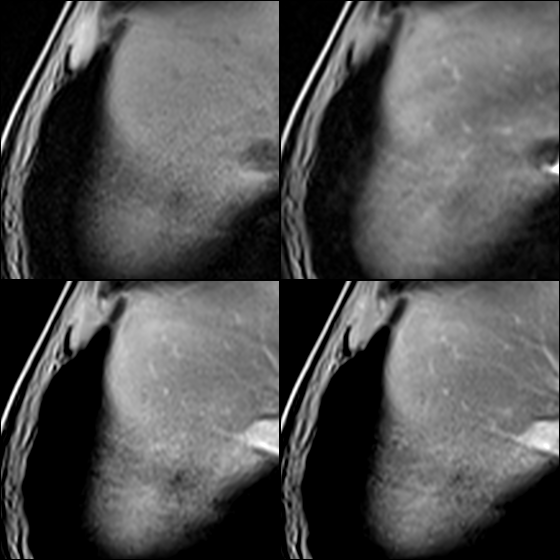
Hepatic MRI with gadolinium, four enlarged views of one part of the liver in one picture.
Tiles from left to right. Upper row: pre-contrast T1; arterial phase. Lower row: portal venous phase; delayed phase.
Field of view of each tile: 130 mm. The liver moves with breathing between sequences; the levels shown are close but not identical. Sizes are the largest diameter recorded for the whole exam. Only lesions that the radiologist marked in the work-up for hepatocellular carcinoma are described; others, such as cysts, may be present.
Summary: No HCC was found on this exam. No cirrhosis was recorded.